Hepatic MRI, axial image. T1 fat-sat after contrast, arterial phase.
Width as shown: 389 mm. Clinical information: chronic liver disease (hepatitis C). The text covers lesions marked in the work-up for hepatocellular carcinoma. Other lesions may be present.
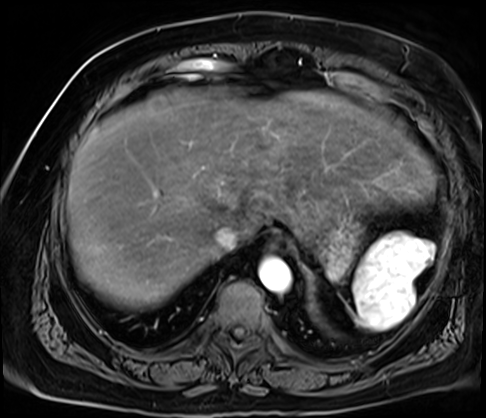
Impression: This patient had no HCC.
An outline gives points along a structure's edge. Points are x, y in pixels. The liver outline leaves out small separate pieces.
Liver outline: (206, 85) (261, 88) (283, 93) (314, 92) (328, 95) (339, 95) (357, 99) (378, 111) (385, 113) (402, 125) (424, 148) (432, 167) (432, 200) (421, 208) (410, 209) (361, 209) (347, 204) (340, 212) (331, 228) (321, 240) (312, 247) (303, 246) (299, 243) (288, 227) (283, 222) (273, 217) (271, 217) (269, 221) (264, 222) (258, 229) (245, 236) (239, 242) (237, 234) (230, 227) (221, 225) (213, 231) (212, 237) (222, 252) (204, 267) (191, 275) (159, 303) (151, 306) (141, 306) (115, 301) (104, 297) (85, 283) (78, 274) (73, 261) (71, 169) (75, 156) (89, 135) (111, 116) (133, 105) (178, 88).